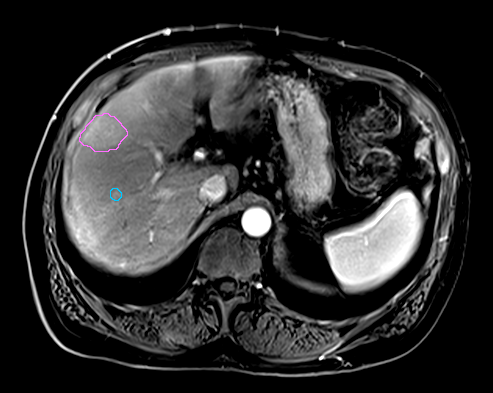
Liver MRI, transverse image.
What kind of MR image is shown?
Fat-suppressed T1, portal venous phase.
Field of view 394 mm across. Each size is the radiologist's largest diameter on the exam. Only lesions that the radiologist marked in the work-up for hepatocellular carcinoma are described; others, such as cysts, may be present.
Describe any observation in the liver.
A 35 mm segment 8 mass is seen. It is brighter than the liver in the portal venous phase and shows no capsule. The radiologist also recorded washout in the portal venous phase, which is hard to see on this image. 9 mm segment 8 nodule. It is about isointense to the liver in the portal venous phase and shows no capsule. It is cut away from its widest part here. Washout in the portal venous phase was recorded for this lesion and is subtle at most on this image.
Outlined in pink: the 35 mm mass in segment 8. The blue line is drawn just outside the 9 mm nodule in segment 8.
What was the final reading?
Whole exam. The 35 mm mass in segment 8: LR-5, biopsy-proven HCC. The 9 mm nodule in segment 8: LR-4, presumed dysplastic nodule.